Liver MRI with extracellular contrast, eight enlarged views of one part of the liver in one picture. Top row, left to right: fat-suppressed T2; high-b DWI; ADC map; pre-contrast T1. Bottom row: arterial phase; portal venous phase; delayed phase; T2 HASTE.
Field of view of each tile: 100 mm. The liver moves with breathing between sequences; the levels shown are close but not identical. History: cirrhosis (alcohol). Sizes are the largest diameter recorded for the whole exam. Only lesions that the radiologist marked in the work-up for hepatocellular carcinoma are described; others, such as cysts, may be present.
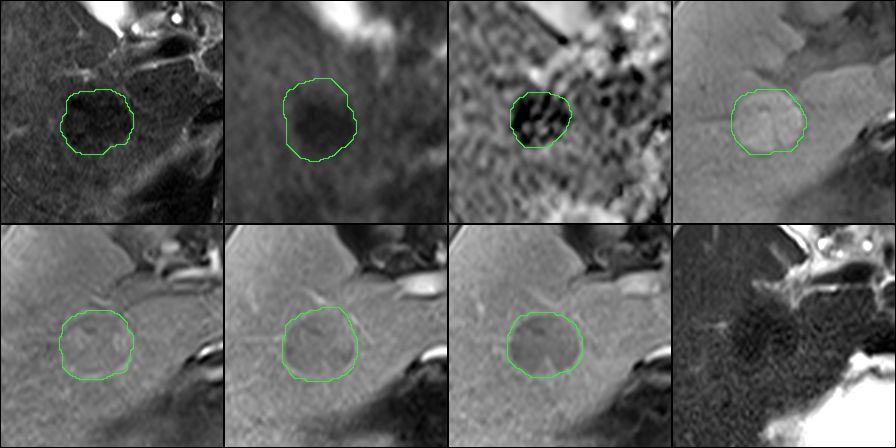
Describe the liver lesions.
There is an observation of 34 mm in segment 5. It is hypointense on T2. It can be seen on high b-value diffusion. It is visible on the ADC map. It is hyperintense on pre-contrast T1. It is about isointense to the liver in the arterial phase. It washes out in the portal venous phase. It washes out in the delayed phase. The radiologist also recorded an enhancing capsule. Arterial phase hyperenhancement was recorded for this lesion but is not obvious on these views.
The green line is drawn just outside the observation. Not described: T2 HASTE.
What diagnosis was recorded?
Observation of 34 mm in segment 5. Major LI-RADS features recorded: arterial phase hyperenhancement, washout and an enhancing capsule. Also recorded: nodule-in-nodule architecture and fat in the lesion. LI-RADS LR-5. Biopsy showed well differentiated hepatocellular carcinoma.